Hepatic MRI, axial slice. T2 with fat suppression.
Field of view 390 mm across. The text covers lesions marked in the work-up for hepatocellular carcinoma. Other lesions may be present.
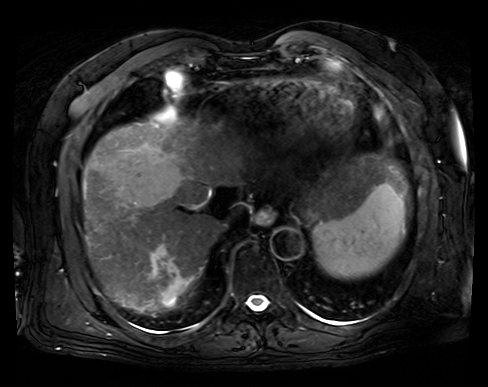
Description: A 7.0 cm segment 8 mass is seen. It is mildly hyperintense on T2.
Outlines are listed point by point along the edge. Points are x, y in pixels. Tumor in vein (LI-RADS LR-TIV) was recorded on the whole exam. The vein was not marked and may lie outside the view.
The outline of the mass runs through 143,146 158,150 176,168 178,175 176,189 163,200 151,203 125,200 118,194 113,180 95,167 97,158 122,158.
Summary: Recorded as hepatocellular carcinoma.